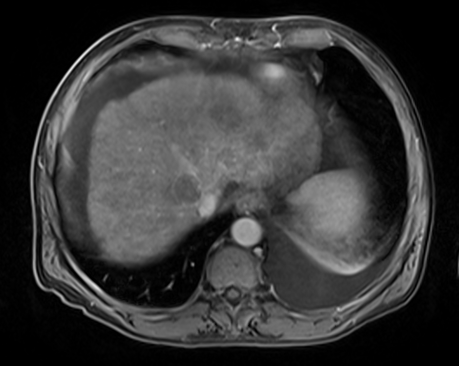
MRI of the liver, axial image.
Arterial phase T1 with fat suppression.
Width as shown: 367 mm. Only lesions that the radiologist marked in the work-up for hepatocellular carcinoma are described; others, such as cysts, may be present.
Findings: There is a lesion of 28 mm in segment VIII. It is darker than the liver in the arterial phase. The radiologist also recorded arterial phase hyperenhancement, which is hard to see on this image.
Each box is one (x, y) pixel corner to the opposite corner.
Position of the lesion: (174, 174) to (200, 203). Box from a second reader's outline: (174, 174) to (200, 204).